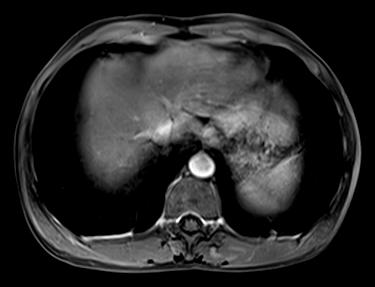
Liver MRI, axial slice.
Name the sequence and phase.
Portal venous phase T1 with fat suppression.
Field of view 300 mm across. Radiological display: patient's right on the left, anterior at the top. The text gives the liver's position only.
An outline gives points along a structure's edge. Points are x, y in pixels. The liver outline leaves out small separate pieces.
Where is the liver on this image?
Liver outline: 165,44 217,44 225,46 245,57 258,57 260,59 264,59 266,66 256,75 254,80 248,86 233,95 205,122 203,122 186,139 186,141 175,147 162,147 153,156 146,172 132,190 125,205 108,205 98,200 93,194 89,178 84,172 81,158 78,155 78,110 80,108 81,86 83,84 84,77 89,68 90,61 96,53 102,53 105,51 137,51 140,53 148,53.